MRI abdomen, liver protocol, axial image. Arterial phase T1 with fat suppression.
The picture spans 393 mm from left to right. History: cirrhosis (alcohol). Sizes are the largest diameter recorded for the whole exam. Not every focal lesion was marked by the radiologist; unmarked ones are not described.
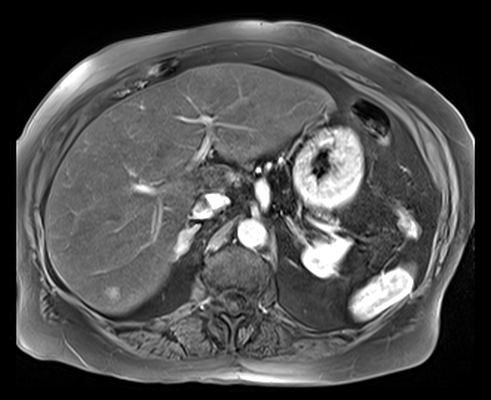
There is a nodule of 16 mm in segment VII. It enhances more than the liver in the arterial phase.
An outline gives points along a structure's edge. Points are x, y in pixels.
The outline of the nodule runs through (110, 286) (116, 286) (119, 289) (119, 300) (113, 304) (107, 300) (105, 295) (105, 290).